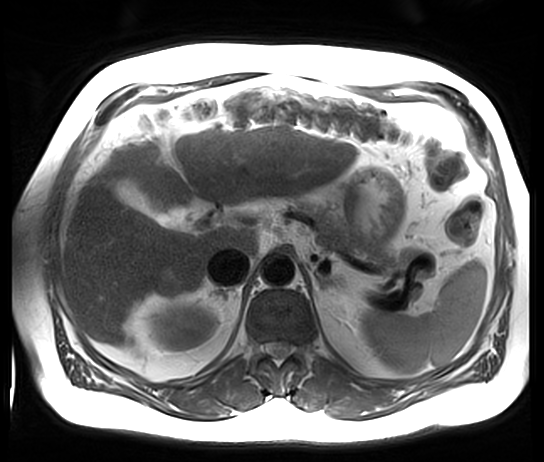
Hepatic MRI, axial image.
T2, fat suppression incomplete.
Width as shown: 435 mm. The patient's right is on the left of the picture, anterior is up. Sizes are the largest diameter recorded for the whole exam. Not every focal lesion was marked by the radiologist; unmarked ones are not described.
Description: This image shows a 32 mm segment VI mass. It is slightly brighter than the liver on T2.
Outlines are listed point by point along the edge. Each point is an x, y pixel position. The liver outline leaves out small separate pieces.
IMPRESSION: Reading of the full exam: LI-RADS LR-5. Diagnosed as hepatocellular carcinoma on imaging.
The outline of the liver runs through 131,141 145,145 152,153 156,163 165,163 173,168 186,184 187,197 181,203 174,204 169,210 169,214 162,216 158,214 138,184 130,179 115,194 113,198 115,202 145,219 170,225 177,229 214,229 219,224 223,224 236,234 246,237 248,252 244,253 234,246 217,248 209,253 204,264 202,277 192,290 173,295 163,295 157,290 148,292 127,316 127,328 134,343 124,349 88,332 74,315 64,291 64,242 67,226 83,185 116,148. Another part of it: 271,125 288,125 300,130 313,130 321,133 328,133 348,143 352,143 359,150 355,154 352,164 340,174 334,176 328,181 320,182 305,189 296,189 294,191 247,192 234,198 214,198 198,192 193,187 178,148 178,140 182,135 187,135 194,131 203,130 211,126 214,128 244,128 246,126.